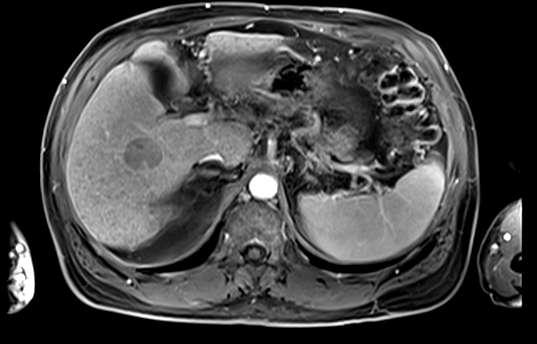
Hepatic MRI, transverse image.
Fat-suppressed T1, delayed phase.
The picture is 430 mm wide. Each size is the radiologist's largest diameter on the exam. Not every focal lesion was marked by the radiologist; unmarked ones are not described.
Description: This image shows a lesion of 34 mm in segment 5. It washes out in the delayed phase. An enhancing capsule in the delayed phase was recorded for this lesion.
IMPRESSION: On the whole exam it was read as LI-RADS category LR-5 (definitely HCC). Biopsy showed well differentiated hepatocellular carcinoma.